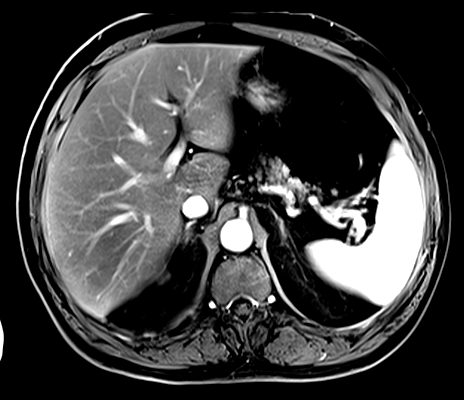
Hepatic MRI, transverse image.
Fat-suppressed T1, delayed phase.
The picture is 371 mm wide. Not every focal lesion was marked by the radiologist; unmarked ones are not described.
Summary: This patient had no HCC. The liver is cirrhotic.